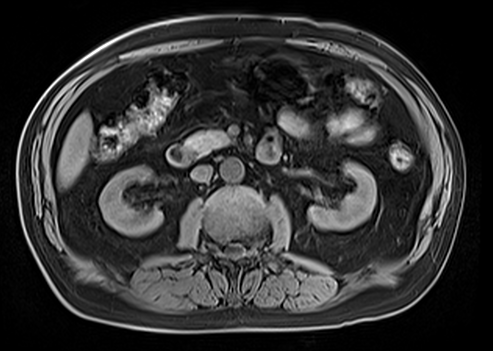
MRI abdomen, liver protocol, axial image.
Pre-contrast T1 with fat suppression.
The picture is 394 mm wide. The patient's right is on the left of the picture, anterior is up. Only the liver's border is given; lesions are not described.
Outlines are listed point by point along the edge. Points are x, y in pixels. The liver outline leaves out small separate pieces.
The outline of the liver runs through (85, 112) (92, 117) (92, 158) (81, 177) (71, 187) (65, 187) (60, 184) (60, 179) (58, 177) (58, 154) (60, 152) (60, 144) (69, 127) (82, 113).